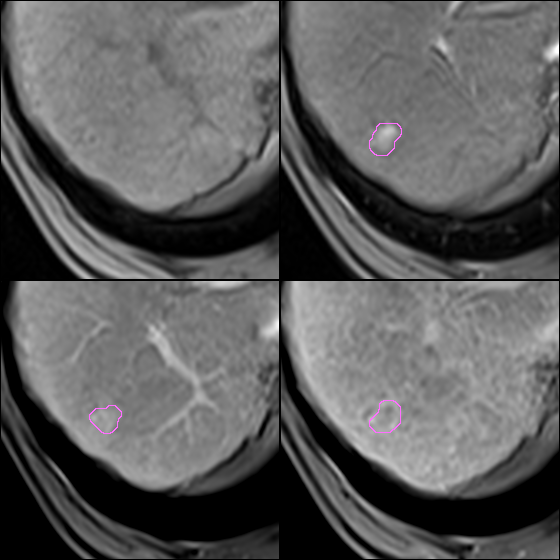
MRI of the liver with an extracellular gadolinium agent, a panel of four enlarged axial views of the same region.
Tiles from left to right. Upper row: pre-contrast T1; arterial phase. Lower row: portal venous phase; delayed phase.
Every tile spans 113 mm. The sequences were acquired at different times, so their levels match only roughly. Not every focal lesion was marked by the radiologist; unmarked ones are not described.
- Findings: There is a 15 mm segment 7 lesion. It is hyperenhancing in the arterial phase. It remains hyperintense to the liver in the portal venous phase without washout. It is partly darker than the liver in the delayed phase (subtle washout) and has an enhancing capsule. It has no correlate on pre-contrast T1.
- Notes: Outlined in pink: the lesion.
- Impression: 15 mm lesion in segment 7. Major LI-RADS features recorded: arterial phase hyperenhancement, washout and an enhancing capsule. LR-5, definitely HCC. HCC by imaging criteria.